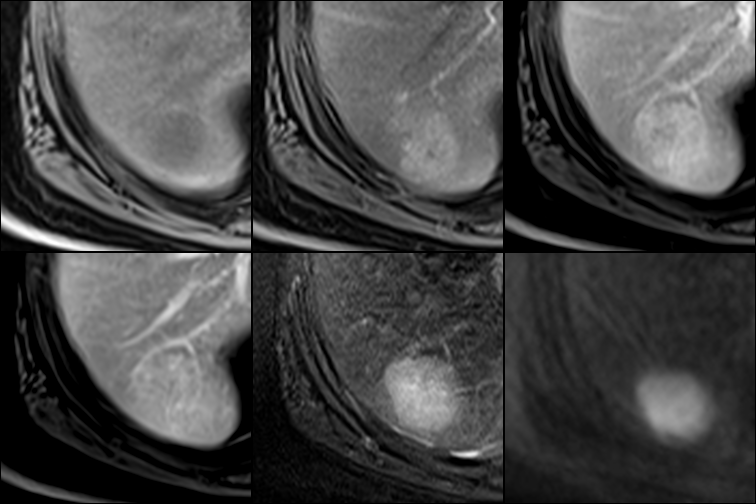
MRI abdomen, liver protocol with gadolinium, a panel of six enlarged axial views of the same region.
Tiles from left to right. Upper row: pre-contrast T1; arterial phase; portal venous phase. Lower row: delayed phase; fat-suppressed T2; high-b DWI.
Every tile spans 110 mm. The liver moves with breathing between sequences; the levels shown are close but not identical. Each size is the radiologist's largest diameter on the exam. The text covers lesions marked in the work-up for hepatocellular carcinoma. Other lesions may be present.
FINDINGS: There is an observation of 50 mm in segments 6 and 7. It is darker than the liver on pre-contrast T1. It enhances more than the liver in the arterial phase. It stays brighter than the liver in the portal venous phase (no washout). It shows no washout in the delayed phase. It is hyperintense on T2. It is much brighter than the liver on high b-value diffusion. The radiologist also recorded an enhancing capsule. These views pass off its widest part.
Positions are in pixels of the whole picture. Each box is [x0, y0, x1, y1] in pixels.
Position of the observation on the high-b DWI tile: [640, 374, 711, 442].
Conclusion: Observation of 50 mm in segments 6 and 7. Also recorded: necrosis. LI-RADS LR-5. Diagnosed as hepatocellular carcinoma on imaging.